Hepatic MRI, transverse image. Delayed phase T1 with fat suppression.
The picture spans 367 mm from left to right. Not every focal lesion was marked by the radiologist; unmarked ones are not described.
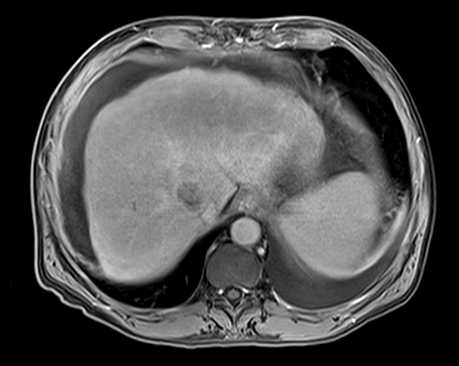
- Findings: This image shows a 2.8 cm segment 8 observation. It is darker than the liver in the delayed phase. An enhancing capsule in the delayed phase was recorded for this lesion. An observation of 2.4 cm in segment 8 is seen. It is darker than the liver in the delayed phase (washout). This slice passes off its center. An enhancing capsule in the delayed phase was recorded for this lesion.
- Impression: Whole exam. The 28 mm observation in segment 8: LR-5, biopsy-proven HCC. The 24 mm observation in segment 8: LR-5, biopsy-proven HCC.